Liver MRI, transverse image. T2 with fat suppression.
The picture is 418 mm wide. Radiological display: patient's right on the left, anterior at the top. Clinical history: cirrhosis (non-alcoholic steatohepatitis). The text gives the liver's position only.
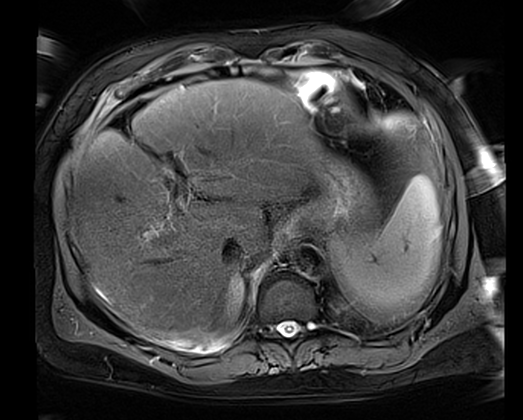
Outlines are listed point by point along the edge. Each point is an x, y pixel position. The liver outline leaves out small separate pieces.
The outline of the liver runs through (223, 78) (250, 79) (273, 87) (290, 98) (301, 110) (310, 128) (315, 146) (315, 164) (301, 191) (265, 199) (261, 203) (258, 209) (263, 238) (257, 248) (248, 251) (234, 237) (226, 237) (220, 244) (220, 263) (236, 272) (243, 285) (241, 304) (232, 322) (214, 333) (161, 333) (146, 328) (127, 315) (96, 278) (76, 226) (78, 177) (95, 140) (104, 131) (111, 131) (144, 157) (159, 180) (167, 197) (168, 209) (174, 215) (183, 215) (194, 206) (232, 200) (231, 197) (203, 190) (192, 179) (180, 155) (170, 150) (148, 147) (133, 130) (134, 120) (156, 99) (169, 92).